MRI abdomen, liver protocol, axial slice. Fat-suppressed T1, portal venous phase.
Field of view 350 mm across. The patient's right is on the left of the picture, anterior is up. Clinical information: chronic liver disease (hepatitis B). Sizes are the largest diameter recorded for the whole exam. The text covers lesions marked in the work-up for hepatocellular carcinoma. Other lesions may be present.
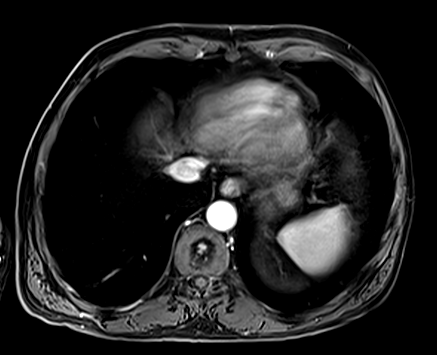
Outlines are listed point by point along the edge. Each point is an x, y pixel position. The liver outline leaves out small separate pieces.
The liver's border passes through (157, 106) (173, 112) (183, 120) (180, 137) (175, 150) (175, 156) (169, 160) (140, 162) (132, 157) (132, 153) (130, 151) (132, 148) (132, 131) (141, 114) (147, 109) (155, 108).